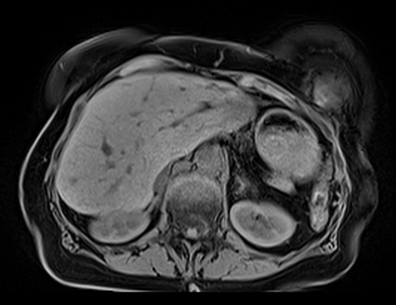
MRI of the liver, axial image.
Unenhanced T1 fat-sat.
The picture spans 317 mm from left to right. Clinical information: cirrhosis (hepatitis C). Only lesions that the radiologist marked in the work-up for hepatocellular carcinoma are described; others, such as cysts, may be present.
Reading: Lesion of 3.2 cm in the liver. It has low signal on pre-contrast T1. This slice passes off its center.